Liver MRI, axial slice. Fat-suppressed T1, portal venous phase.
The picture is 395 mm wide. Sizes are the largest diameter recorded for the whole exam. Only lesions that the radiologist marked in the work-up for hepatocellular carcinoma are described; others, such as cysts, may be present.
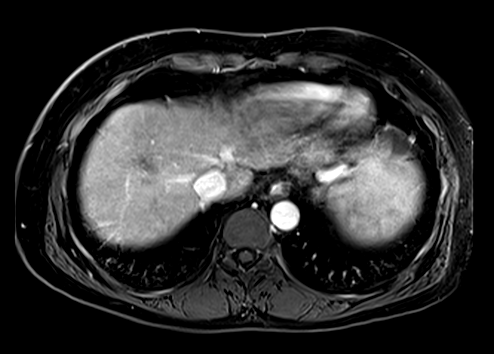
- Findings: There is a lesion of 37 mm in segment 2. It is darker than the liver in the portal venous phase (washout) and shows no capsule.
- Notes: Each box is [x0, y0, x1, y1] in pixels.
- Position: The lesion lies within [289, 139, 324, 166].
- Impression: Reading of the full exam: LR-5, definitely HCC. Diagnosed as hepatocellular carcinoma on imaging.